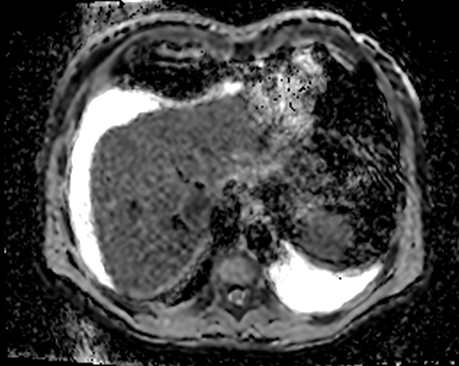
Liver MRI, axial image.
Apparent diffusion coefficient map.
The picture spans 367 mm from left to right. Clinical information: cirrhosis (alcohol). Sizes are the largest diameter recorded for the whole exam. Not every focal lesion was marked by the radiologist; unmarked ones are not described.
{"findings": "28 mm lesion in segment 8. It has a lower ADC than the liver.",
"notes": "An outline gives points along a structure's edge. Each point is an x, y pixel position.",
"position": "Outline of the lesion: 192,193 200,193 207,198 205,225 203,227 194,227 187,222 183,216 183,202 187,196.", "impression": "With all sequences, the radiologist's category is LI-RADS category LR-5 (definitely HCC). Tissue diagnosis: HCC."}